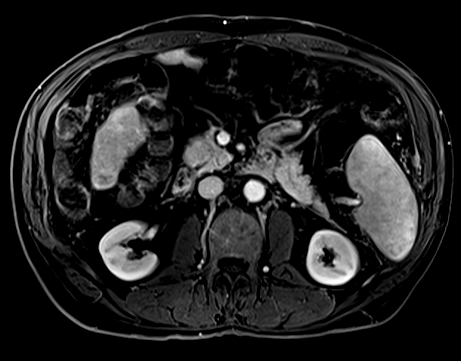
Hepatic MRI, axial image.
Portal venous phase T1 with fat suppression.
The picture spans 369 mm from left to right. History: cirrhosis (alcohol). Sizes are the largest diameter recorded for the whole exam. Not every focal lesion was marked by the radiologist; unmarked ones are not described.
Reading: There is a 23 mm lesion in segment 6. It washes out in the portal venous phase and has an enhancing capsule.
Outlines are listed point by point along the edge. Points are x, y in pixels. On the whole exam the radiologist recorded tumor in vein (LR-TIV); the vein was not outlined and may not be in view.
The outline of the lesion runs through 101,170 111,170 115,173 116,175 114,178 114,183 110,187 98,188 92,181 92,178 96,172.